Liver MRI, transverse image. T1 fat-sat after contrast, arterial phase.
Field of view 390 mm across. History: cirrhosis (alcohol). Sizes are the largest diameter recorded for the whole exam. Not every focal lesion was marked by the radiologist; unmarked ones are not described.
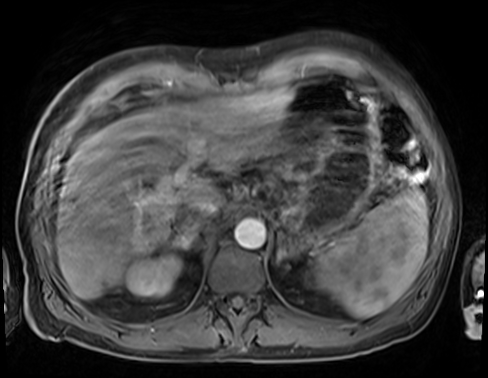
This patient had no HCC.